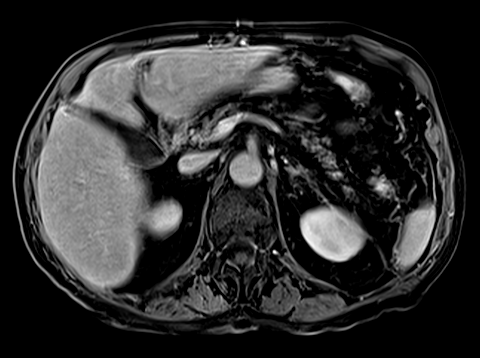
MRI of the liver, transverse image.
Fat-suppressed T1, delayed phase.
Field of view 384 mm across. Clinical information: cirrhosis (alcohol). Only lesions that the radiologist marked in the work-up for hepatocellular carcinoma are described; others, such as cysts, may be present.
IMPRESSION: No HCC was found on this exam.